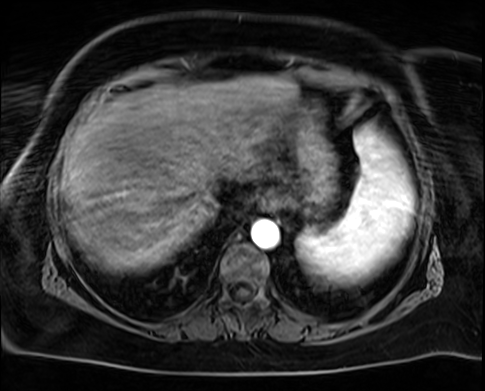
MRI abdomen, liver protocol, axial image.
Arterial phase T1 with fat suppression.
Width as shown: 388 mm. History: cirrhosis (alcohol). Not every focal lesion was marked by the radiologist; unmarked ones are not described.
Summary: No HCC was found on this exam.